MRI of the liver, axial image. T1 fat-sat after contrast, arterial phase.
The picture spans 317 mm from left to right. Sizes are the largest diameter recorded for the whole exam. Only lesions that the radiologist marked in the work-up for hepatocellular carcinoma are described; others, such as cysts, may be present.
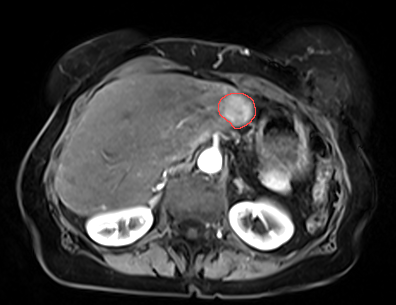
Reading: Mass of 3.2 cm in the liver. It is hyperenhancing in the arterial phase.
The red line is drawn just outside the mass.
IMPRESSION: With all sequences, the radiologist's category is LI-RADS LR-5. Biopsy showed moderately differentiated hepatocellular carcinoma.